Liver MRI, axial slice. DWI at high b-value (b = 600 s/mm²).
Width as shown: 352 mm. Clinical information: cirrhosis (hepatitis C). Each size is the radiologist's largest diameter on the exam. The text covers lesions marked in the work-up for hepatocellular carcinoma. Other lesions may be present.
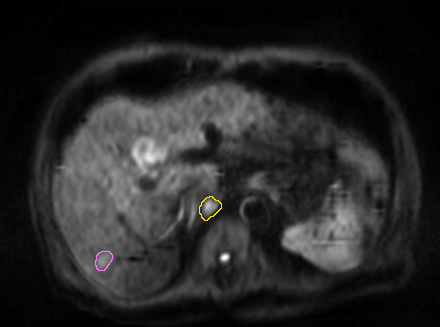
Reading: A 1.5 cm observation in segment 7 is seen. It is brighter than the liver on high b-value diffusion. This image shows a 1.7 cm observation in segment 1. It is hyperintense on high b-value diffusion.
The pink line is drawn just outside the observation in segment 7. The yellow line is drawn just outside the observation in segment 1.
Impression: Whole exam. The observation in segment 7: LR-5, HCC by imaging. The observation in segment 1: LR-5, HCC by imaging.